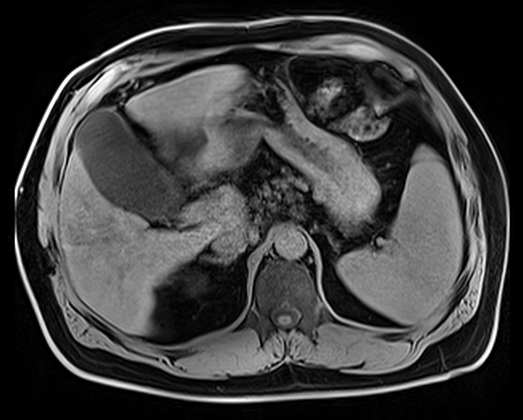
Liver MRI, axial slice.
Fat-suppressed T1 before contrast.
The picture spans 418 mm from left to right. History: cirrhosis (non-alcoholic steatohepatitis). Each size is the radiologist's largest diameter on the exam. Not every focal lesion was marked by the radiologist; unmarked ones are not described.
A 21 mm lesion in segment 6 is seen. It has nearly the same signal as the liver on pre-contrast T1. It is cut away from its widest part here.
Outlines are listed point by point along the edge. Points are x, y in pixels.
Outline of the lesion: 97,256 104,256 107,259 107,268 105,271 100,273 93,268 93,260. Reading of the full exam: LI-RADS LR-3. Recorded as a presumed dysplastic nodule; not diagnosed as HCC.